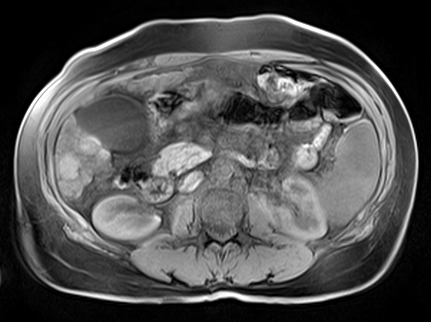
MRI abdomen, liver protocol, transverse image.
Pre-contrast T1 with fat suppression.
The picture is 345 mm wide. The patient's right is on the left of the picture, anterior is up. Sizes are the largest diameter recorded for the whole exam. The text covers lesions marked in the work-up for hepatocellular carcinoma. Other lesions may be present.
Findings: This image shows a 21 mm segment VI lesion. It is hyperintense on pre-contrast T1. 18 mm segment VI lesion. It is brighter than the liver on pre-contrast T1.
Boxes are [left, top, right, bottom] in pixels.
Position of the 21 mm lesion in segment VI: [60, 155, 79, 179]. Position of the 18 mm lesion in segment VI: [81, 137, 101, 154].
Summary: Whole exam. The 21 mm lesion in segment VI: LR-5, HCC by imaging. The 18 mm lesion in segment VI: LR-5, HCC by imaging.